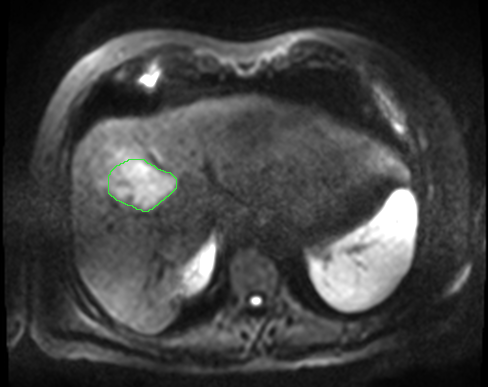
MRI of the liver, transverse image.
DWI at high b-value, b800.
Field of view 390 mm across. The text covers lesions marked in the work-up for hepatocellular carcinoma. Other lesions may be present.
Reading: This image shows a lesion of 70 mm in segment VIII. It is hyperintense on high b-value diffusion. It is cut away from its widest part here.
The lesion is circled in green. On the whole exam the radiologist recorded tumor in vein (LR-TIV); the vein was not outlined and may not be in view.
Summary: Recorded as hepatocellular carcinoma.